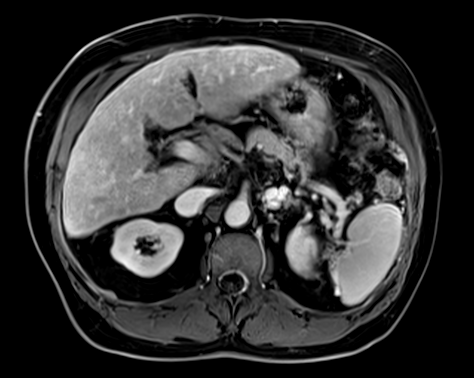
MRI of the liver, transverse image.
T1 fat-sat after contrast, delayed phase.
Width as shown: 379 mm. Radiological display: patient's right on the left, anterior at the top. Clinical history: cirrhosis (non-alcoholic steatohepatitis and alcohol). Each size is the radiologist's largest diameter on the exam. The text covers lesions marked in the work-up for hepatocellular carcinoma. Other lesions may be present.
- Findings: There is a 6.3 cm mass in segments 5, 6, 7 and 8. It remains hyperintense to the liver in the delayed phase without washout and has no enhancing capsule. It is cut away from its widest part here.
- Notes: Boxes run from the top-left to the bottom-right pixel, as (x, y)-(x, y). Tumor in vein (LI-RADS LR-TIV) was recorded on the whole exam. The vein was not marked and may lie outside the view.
- Position: The mass lies within (65, 145)-(113, 196).
- Impression: Biopsy: hepatocellular carcinoma.